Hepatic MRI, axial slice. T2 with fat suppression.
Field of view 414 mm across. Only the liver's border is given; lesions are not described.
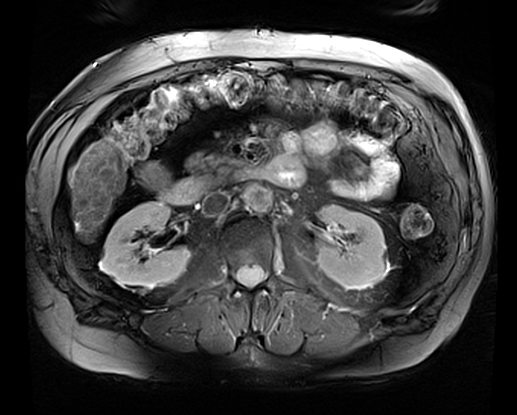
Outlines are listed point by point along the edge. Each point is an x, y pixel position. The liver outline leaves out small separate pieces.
Liver outline: (102, 140) (110, 142) (122, 157) (123, 177) (117, 192) (108, 198) (108, 209) (97, 229) (96, 235) (89, 243) (82, 243) (79, 240) (79, 228) (83, 224) (80, 221) (74, 220) (71, 214) (71, 186) (76, 170) (83, 157) (91, 148).